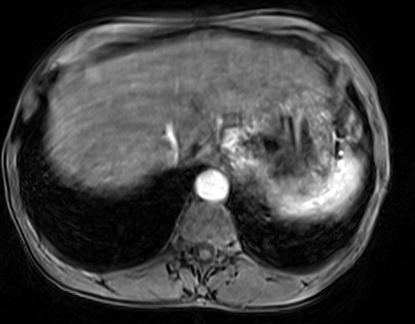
MRI of the liver, transverse image.
T1 fat-sat after contrast, arterial phase.
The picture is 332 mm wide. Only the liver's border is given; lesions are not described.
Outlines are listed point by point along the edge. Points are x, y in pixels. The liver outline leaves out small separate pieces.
Liver outline: (217, 47) (263, 47) (287, 51) (297, 56) (307, 64) (325, 89) (304, 83) (292, 83) (265, 100) (259, 102) (243, 105) (222, 105) (210, 116) (209, 133) (208, 132) (191, 145) (183, 148) (181, 140) (177, 134) (175, 123) (172, 120) (165, 120) (163, 122) (161, 137) (169, 143) (171, 147) (171, 155) (158, 165) (135, 175) (119, 178) (92, 178) (76, 173) (71, 169) (61, 154) (56, 138) (56, 126) (60, 101) (63, 94) (70, 86) (89, 75) (117, 68) (143, 57) (161, 54) (193, 53).